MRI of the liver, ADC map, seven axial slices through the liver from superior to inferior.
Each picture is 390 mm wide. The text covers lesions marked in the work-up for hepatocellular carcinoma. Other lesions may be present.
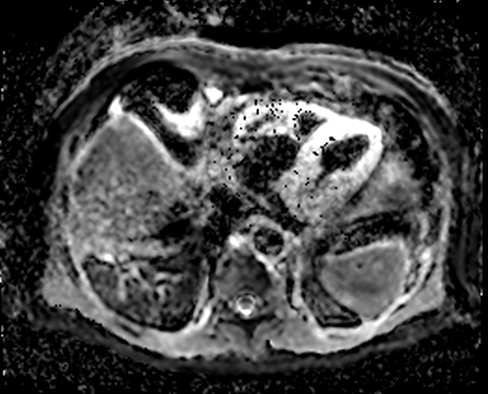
Image 1 of 7
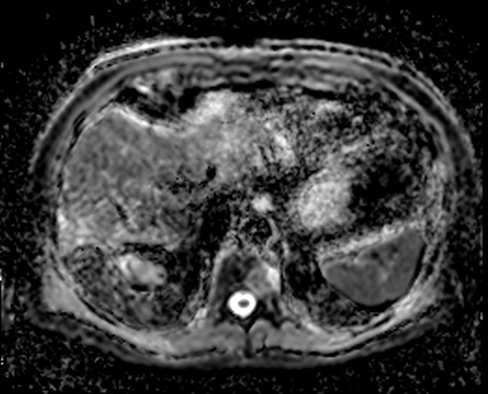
Image 2 of 7
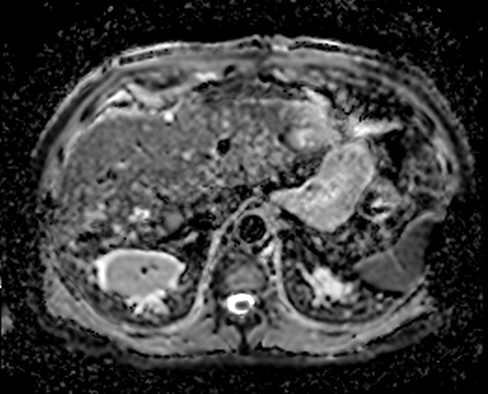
Image 3 of 7
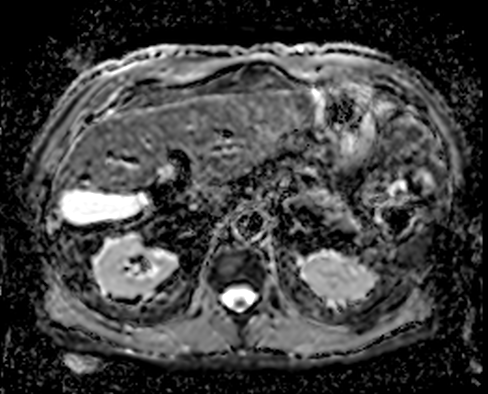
Image 4 of 7
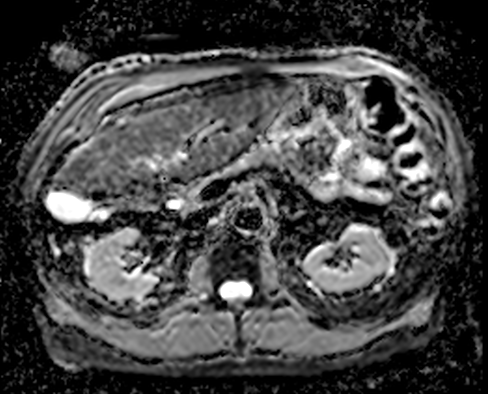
Image 5 of 7
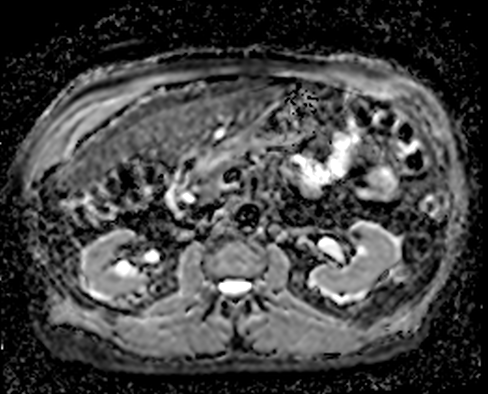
Image 6 of 7
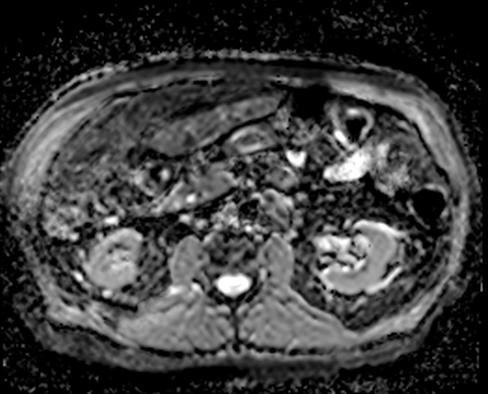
Image 7 of 7
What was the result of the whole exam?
No HCC was found on this exam. The liver is cirrhotic.